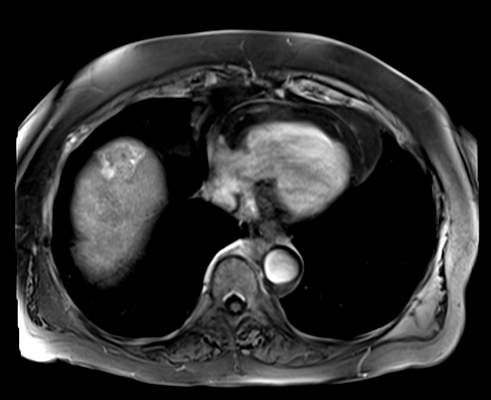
MRI abdomen, liver protocol, T1 fat-sat after contrast, portal venous phase, seven axial slices through the liver from superior to inferior.
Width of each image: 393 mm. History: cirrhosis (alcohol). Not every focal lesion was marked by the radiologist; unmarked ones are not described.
Image 1: A 57 mm segment 8 mass is about isointense to the liver in the portal venous phase.
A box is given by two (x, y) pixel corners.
Bounding box of the 57 mm mass in segment 8: (99, 139)-(143, 180).
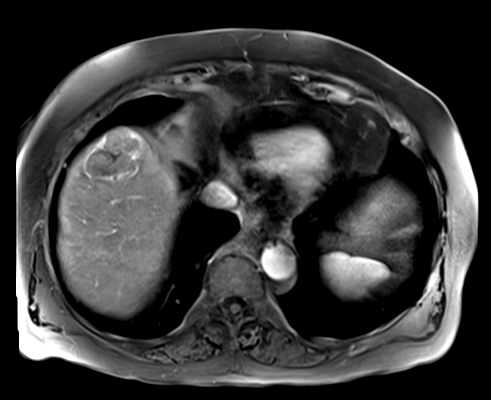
Image 2: The 57 mm mass in segment 8 is seen again. The 57 mm mass in segment 8 lies within (84, 127)-(141, 180).
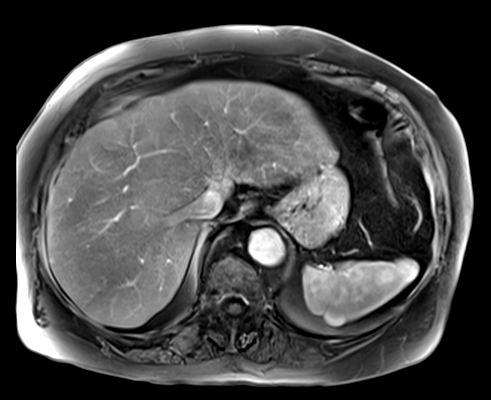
Image 3: The 57 mm mass in segment 8 is seen again. Position of the 57 mm mass in segment 8: (89, 141)-(134, 172).
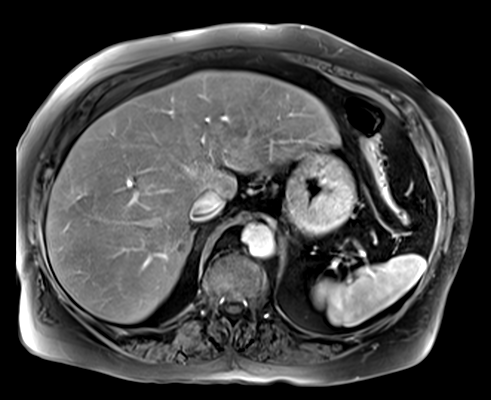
Image 4: A 13 mm nodule in segment 8 is about isointense to the liver in the portal venous phase and is bordered by an enhancing capsule. Position of the 13 mm nodule in segment 8: (147, 184)-(156, 195). A 12 mm nodule in segment 6 washes out in the portal venous phase and is bordered by an enhancing capsule. Position of the nodule in segment 6: (176, 242)-(186, 254).
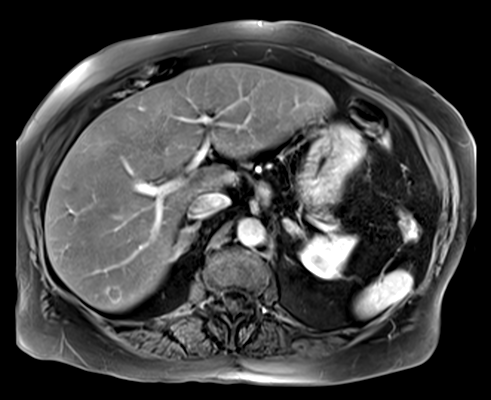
Image 5: A 16 mm nodule in segment 7 is about isointense to the liver in the portal venous phase and has an enhancing capsule. Position of the nodule in segment 7: (107, 286)-(121, 303).
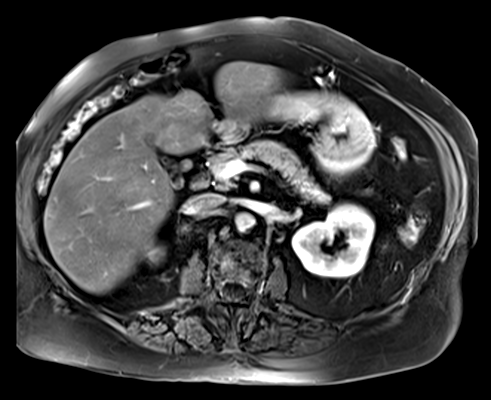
Image 6
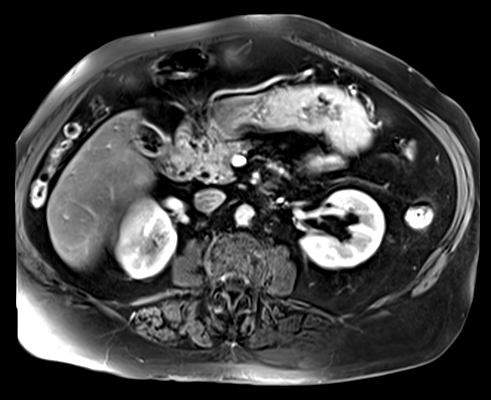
Image 7
Four lesions marked on this exam: 12 mm segment 6 nodule, LR-5, HCC by imaging; nodule of 16 mm in segment 7, LR-5, HCC by imaging; 13 mm nodule in segment 8, LR-5, HCC by imaging; 57 mm segment 8 mass, LR-5, HCC by imaging. Multiple tumors, beyond early stage by the Barcelona criteria. The radiologist recorded mild cirrhotic distortion.